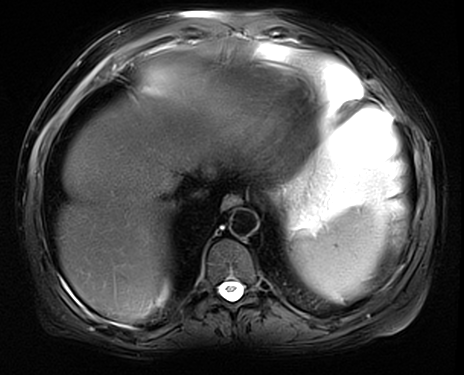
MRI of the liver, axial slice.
T2 with fat suppression.
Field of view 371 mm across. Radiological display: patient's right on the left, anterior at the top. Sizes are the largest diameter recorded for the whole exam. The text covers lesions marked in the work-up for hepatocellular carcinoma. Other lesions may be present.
Conclusion: No hepatocellular carcinoma was diagnosed in this patient. Background: cirrhosis.